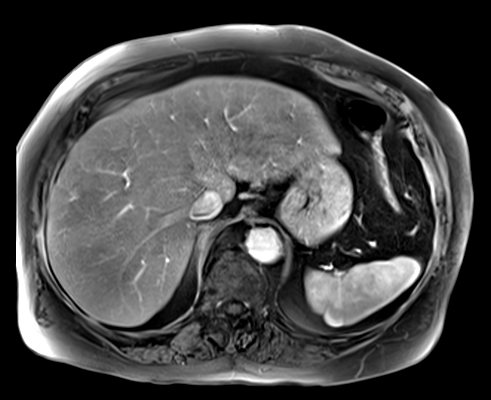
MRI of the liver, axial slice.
T1 fat-sat after contrast, portal venous phase.
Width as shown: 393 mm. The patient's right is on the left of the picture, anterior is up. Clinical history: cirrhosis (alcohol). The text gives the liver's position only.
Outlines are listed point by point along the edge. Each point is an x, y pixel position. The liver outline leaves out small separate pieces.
The outline of the liver runs through 199,77 257,78 259,80 277,81 279,83 289,84 303,90 324,117 328,126 331,127 336,134 337,149 328,159 306,166 294,174 285,175 279,178 251,178 249,180 238,181 235,184 233,196 227,198 224,205 202,224 195,243 184,262 181,281 168,304 142,327 113,327 84,310 71,297 62,285 47,255 49,221 50,214 52,212 52,200 53,193 55,191 55,175 59,157 87,123 96,117 103,115 108,110 133,103 150,93.